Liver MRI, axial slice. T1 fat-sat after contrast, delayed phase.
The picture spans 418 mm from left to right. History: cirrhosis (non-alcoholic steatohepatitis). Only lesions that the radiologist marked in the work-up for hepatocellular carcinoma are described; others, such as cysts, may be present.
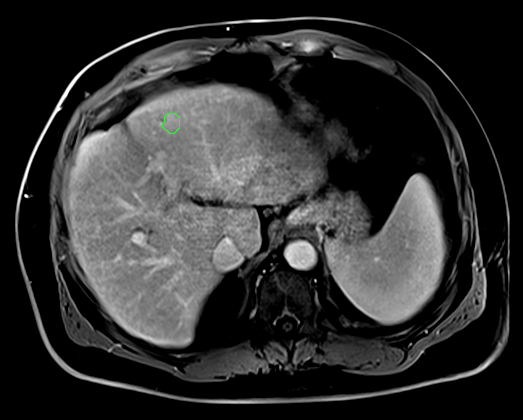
This image shows a segment 2 nodule. It shows no washout in the delayed phase and has no enhancing capsule. It is cut away from its widest part here.
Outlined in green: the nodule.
Reading of the full exam: LR-4 (probably HCC). The radiologist's working diagnosis was a dysplastic nodule.